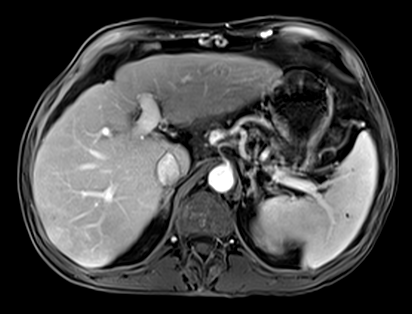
MRI of the liver, axial slice.
T1 fat-sat after contrast, portal venous phase.
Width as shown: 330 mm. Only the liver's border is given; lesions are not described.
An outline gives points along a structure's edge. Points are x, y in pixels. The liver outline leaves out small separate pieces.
The outline of the liver runs through 157,56 208,56 210,58 266,61 275,64 282,74 274,85 266,89 255,100 243,104 210,126 186,128 175,123 171,125 169,129 181,142 190,157 189,172 184,180 168,197 143,236 123,257 103,267 85,266 61,248 41,224 41,221 35,212 35,152 49,127 76,99 80,98 95,84 112,78 116,72 128,62 139,58 155,58.